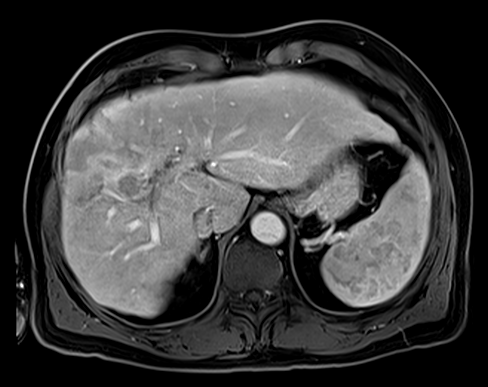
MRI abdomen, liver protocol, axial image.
Portal venous phase T1 with fat suppression.
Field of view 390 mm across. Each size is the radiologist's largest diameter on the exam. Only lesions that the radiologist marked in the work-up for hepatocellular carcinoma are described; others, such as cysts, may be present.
A 70 mm segment 8 lesion is seen. It washes out in the portal venous phase and has an enhancing capsule. This slice passes off its center.
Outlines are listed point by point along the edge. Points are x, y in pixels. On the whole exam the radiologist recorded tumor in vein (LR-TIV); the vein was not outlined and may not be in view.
Outline of the lesion: 103,157 116,157 118,159 134,162 144,172 146,172 146,191 135,199 123,199 115,195 104,184 102,168 99,163. Recorded diagnosis: HCC.